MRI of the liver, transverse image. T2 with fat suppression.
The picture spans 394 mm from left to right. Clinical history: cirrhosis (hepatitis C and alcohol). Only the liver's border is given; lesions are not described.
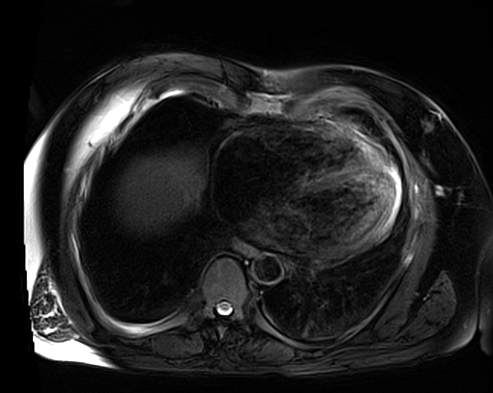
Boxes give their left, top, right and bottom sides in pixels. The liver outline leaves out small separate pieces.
The liver lies within left=120, top=152, right=201, bottom=233.